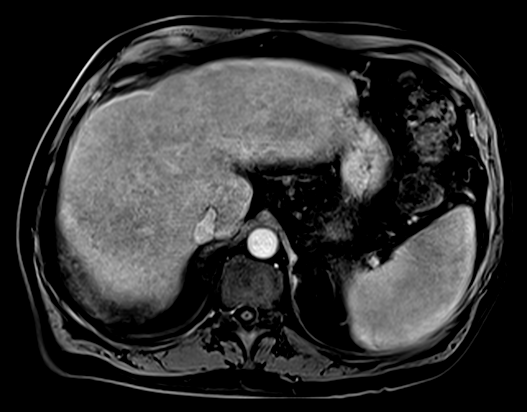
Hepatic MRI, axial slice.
Portal venous phase T1 with fat suppression.
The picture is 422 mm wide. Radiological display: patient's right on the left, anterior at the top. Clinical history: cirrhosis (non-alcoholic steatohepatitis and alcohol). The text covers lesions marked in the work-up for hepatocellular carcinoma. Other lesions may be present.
- Impression: No hepatocellular carcinoma was diagnosed in this patient.